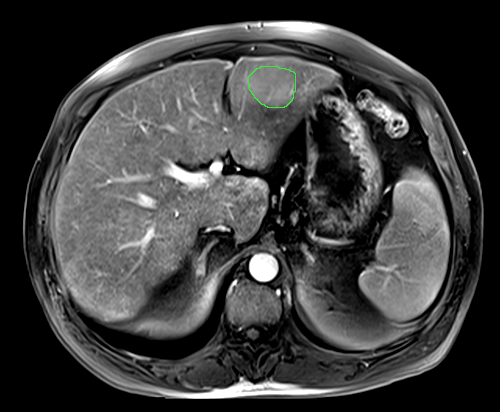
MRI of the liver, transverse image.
Portal venous phase T1 with fat suppression.
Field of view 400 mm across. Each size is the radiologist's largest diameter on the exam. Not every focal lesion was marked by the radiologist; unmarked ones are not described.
{"findings": "There is a 42 mm lesion in segment 3. It is brighter than the liver in the portal venous phase. The radiologist also recorded an enhancing capsule in the portal venous phase. Washout in the portal venous phase was recorded for this lesion but is not obvious on this image.",
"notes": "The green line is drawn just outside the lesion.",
"impression": "With all sequences, the radiologist's category is LR-5 (definitely HCC). HCC by imaging criteria."}